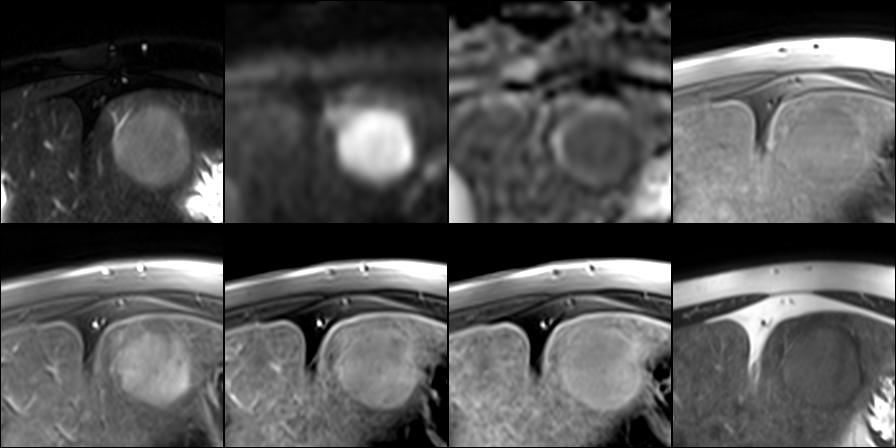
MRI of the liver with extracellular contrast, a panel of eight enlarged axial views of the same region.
Tiles from left to right. Upper row: fat-suppressed T2; high-b DWI; ADC map; pre-contrast T1. Lower row: arterial phase; portal venous phase; delayed phase; T2 HASTE.
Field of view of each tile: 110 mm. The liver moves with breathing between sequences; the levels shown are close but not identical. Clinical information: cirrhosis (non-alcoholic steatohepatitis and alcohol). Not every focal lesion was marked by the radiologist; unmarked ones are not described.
This image shows a 42 mm lesion in segment 3. It is hyperintense on T2. It is markedly hyperintense on high b-value diffusion. It can be seen on the ADC map. It is about isointense to the liver on pre-contrast T1. It is hyperenhancing in the arterial phase. It is brighter than the liver in the portal venous phase and is bordered by an enhancing capsule. It has nearly the same signal as the liver in the delayed phase. The radiologist also recorded washout, which is at most subtle on these views.
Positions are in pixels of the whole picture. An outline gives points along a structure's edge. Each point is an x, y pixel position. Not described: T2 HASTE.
On the high-b DWI tile, the outline of the lesion runs through 354,111 395,111 410,120 411,162 403,175 387,183 368,183 362,177 339,168 338,136 345,126 345,120. On the fat-suppressed T2 tile, the outline of the lesion runs through 146,108 167,109 182,120 187,132 188,162 179,175 164,185 145,185 135,180 117,162 114,153 114,143 119,133 134,115. LI-RADS LR-5. Diagnosed as hepatocellular carcinoma on imaging.